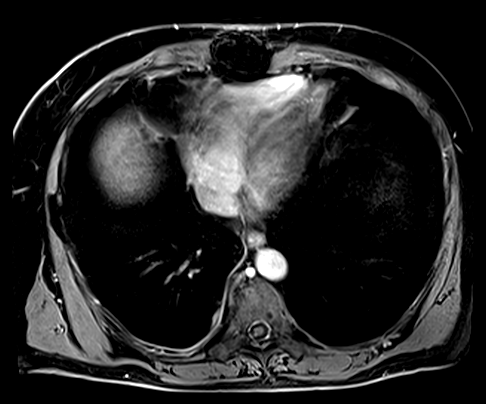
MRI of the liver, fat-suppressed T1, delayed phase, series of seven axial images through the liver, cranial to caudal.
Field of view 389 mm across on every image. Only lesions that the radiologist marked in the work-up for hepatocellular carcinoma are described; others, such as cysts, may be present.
Image 1
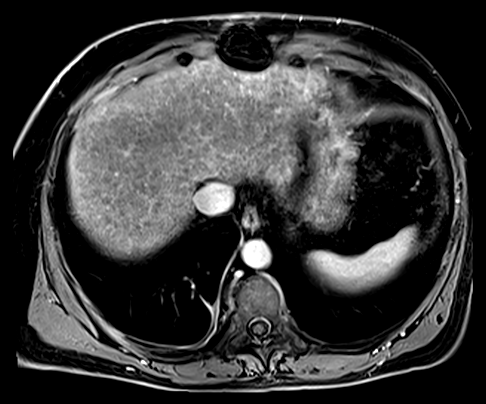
Image 2
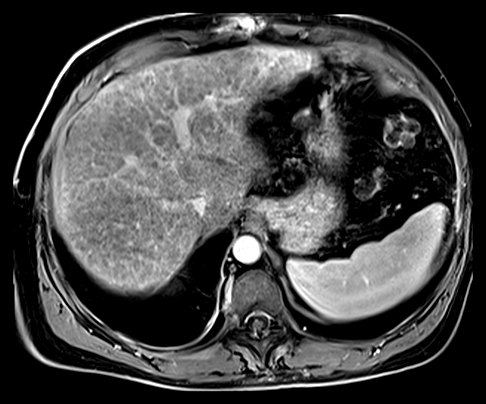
Image 3
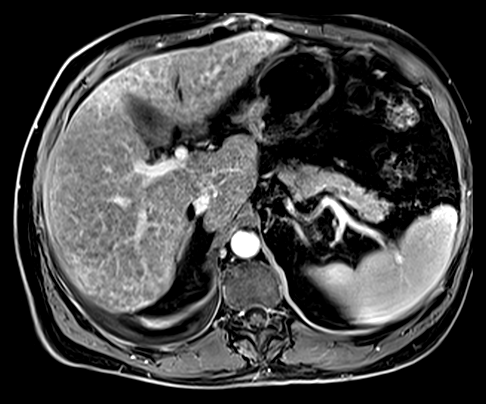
Image 4
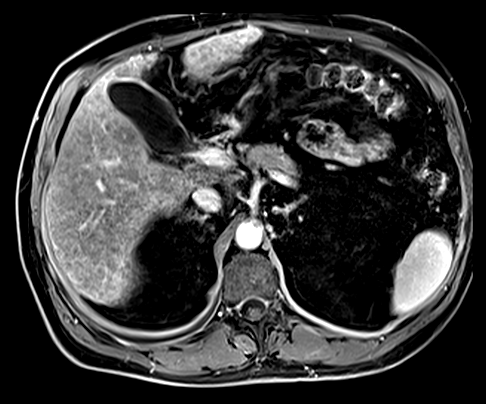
Image 5
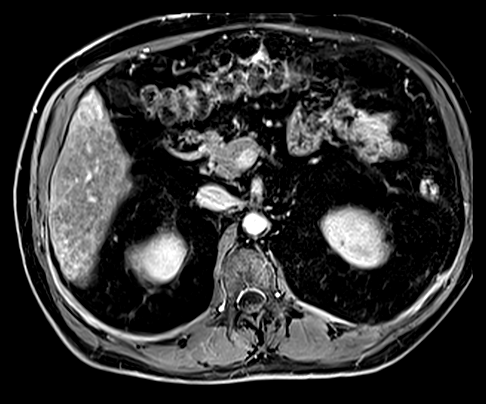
Image 6
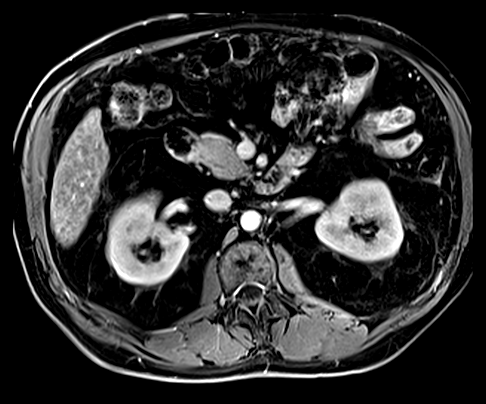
Image 7
{"impression": "No HCC was found on this exam. Known cirrhosis."}